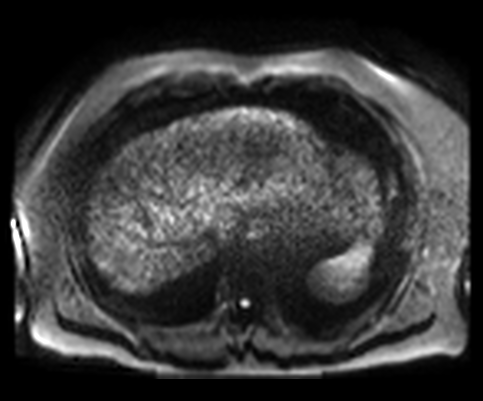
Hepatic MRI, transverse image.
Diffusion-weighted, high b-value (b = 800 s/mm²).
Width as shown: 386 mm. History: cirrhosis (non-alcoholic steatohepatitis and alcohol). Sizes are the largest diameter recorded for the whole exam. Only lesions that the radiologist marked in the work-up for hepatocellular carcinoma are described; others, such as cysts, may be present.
No HCC was found on this exam.